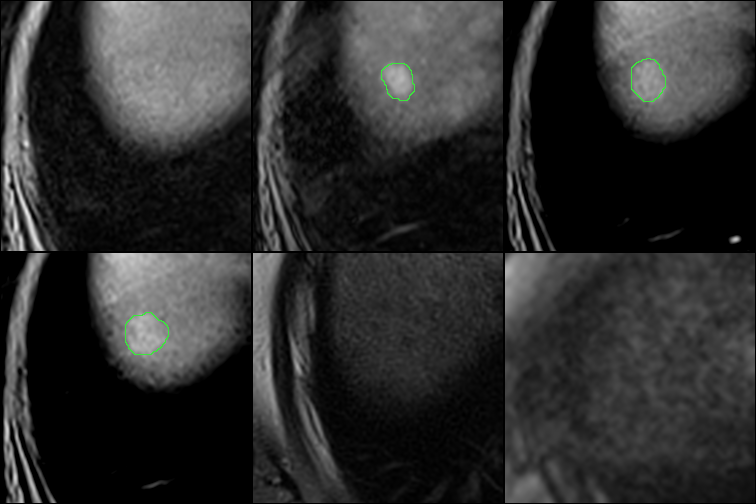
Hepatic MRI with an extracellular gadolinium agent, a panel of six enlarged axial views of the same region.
Top row, left to right: pre-contrast T1; arterial phase; portal venous phase. Bottom row: delayed phase; fat-suppressed T2; high-b DWI.
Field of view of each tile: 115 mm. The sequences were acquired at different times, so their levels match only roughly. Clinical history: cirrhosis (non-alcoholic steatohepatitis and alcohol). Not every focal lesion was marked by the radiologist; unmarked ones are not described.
FINDINGS: There is a 1.9 cm lesion in segment 8. It shows arterial phase hyperenhancement. It is brighter than the liver in the portal venous phase and shows no capsule. It is brighter than the liver in the delayed phase. It has no correlate on pre-contrast T1, on T2 or on high b-value diffusion. Washout was recorded for this lesion but is not obvious on these views.
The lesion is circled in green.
Impression: 1.9 cm lesion in segment 8. Major features: arterial phase hyperenhancement and washout. LI-RADS category LR-4 (probably HCC). The major features alone would give LR-5; the radiologist chose one step lower. The radiologist's working diagnosis was a dysplastic nodule.